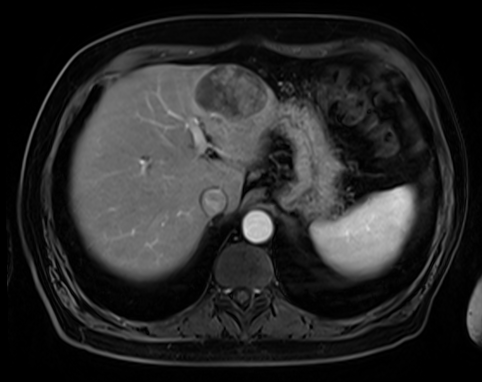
MRI abdomen, liver protocol, axial slice.
Arterial phase T1 with fat suppression.
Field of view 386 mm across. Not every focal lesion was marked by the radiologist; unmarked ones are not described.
- Findings: This image shows a lesion of 62 mm in segments 2 and 3. It is darker than the liver in the arterial phase. Arterial phase hyperenhancement was recorded for this lesion but is not obvious on this image.
- Impression: Reading of the full exam: LR-5 (definitely HCC). Diagnosed as hepatocellular carcinoma on imaging.